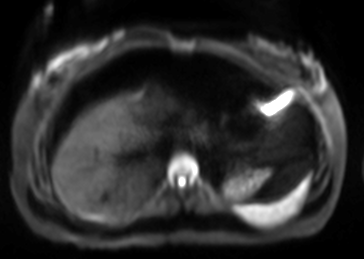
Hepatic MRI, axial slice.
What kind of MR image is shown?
Diffusion-weighted, high b-value (b = 600).
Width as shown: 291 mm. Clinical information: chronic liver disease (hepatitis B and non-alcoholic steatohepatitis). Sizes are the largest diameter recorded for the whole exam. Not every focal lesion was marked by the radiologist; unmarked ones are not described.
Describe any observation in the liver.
No hepatocellular carcinoma was diagnosed in this patient.